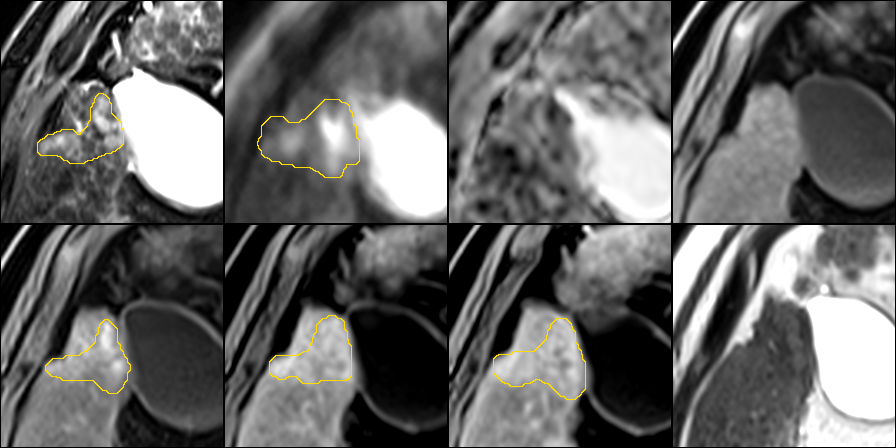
MRI abdomen, liver protocol with gadolinium, eight enlarged views of one part of the liver in one picture.
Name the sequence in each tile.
Tiles from left to right. Upper row: fat-suppressed T2; high-b DWI; ADC map; pre-contrast T1. Lower row: arterial phase; portal venous phase; delayed phase; T2 HASTE.
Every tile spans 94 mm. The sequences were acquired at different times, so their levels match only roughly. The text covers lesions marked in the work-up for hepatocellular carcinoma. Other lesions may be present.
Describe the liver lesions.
There is a 48 mm lesion in segment 5. It is mildly hyperintense on T2. It is brighter than the liver on high b-value diffusion. It shows arterial phase hyperenhancement. It is brighter than the liver in the portal venous phase and has an enhancing capsule. It is brighter than the liver in the delayed phase. It is not visible on the ADC map or on pre-contrast T1. Washout was recorded for this lesion but is not obvious on these views.
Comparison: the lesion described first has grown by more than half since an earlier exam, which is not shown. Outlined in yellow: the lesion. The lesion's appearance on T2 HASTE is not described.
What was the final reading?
Lesion of 48 mm in segment 5. LR-5 (definitely HCC). Tissue diagnosis: well differentiated HCC.